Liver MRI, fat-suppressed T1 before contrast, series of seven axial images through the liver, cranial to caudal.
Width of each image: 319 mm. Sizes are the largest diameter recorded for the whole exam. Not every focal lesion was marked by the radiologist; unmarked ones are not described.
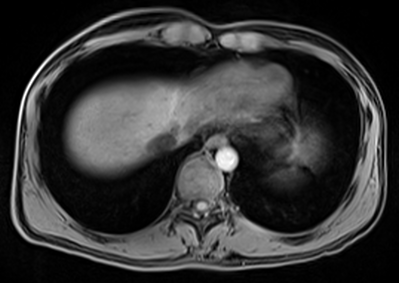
Image 1
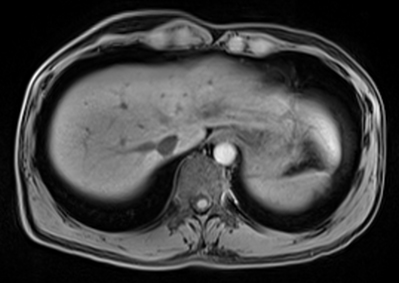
Image 2
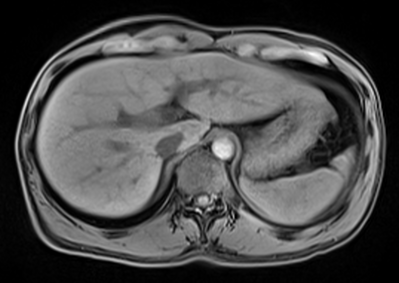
Image 3
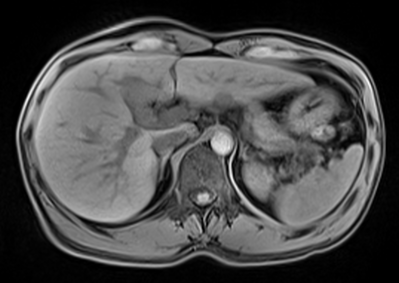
Image 4: A lesion of 18 mm in segment 3 is darker than the liver on pre-contrast T1.
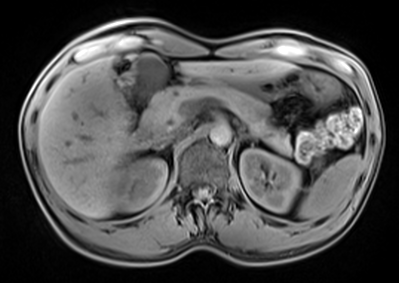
Image 5
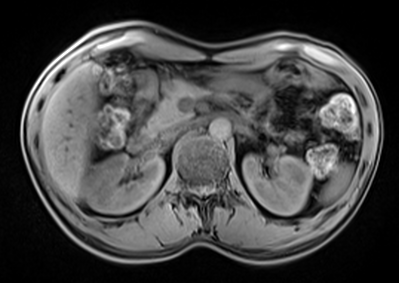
Image 6
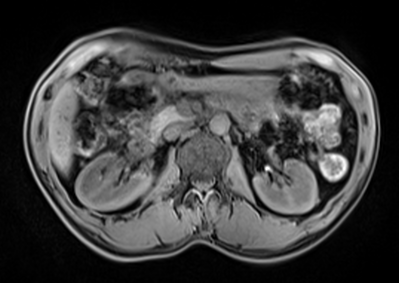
Image 7
{"impression": "One lesion marked on this exam: 18 mm segment 3 lesion, LR-5, biopsy-proven HCC. Recorded pattern: single tumor; Barcelona criteria: very early stage. Known cirrhosis. Background liver as recorded for the exam: mild cirrhotic distortion."}